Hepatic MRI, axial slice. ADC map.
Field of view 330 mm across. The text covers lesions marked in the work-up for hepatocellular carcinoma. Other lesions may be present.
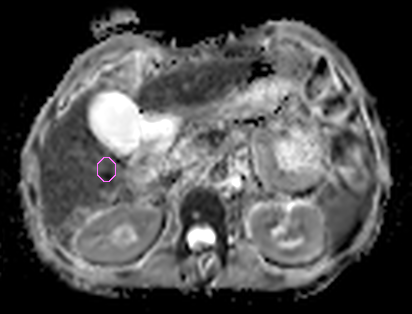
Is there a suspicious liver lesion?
There is a 15 mm segment 5 observation. It can be seen on the ADC map.
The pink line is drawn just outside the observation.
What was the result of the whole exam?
With all sequences, the radiologist's category is LI-RADS category LR-4 (probably HCC). Tissue diagnosis: moderately differentiated HCC.